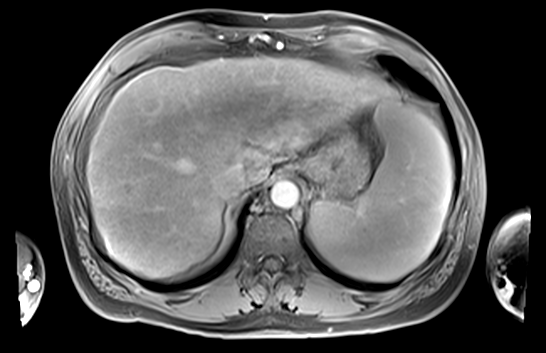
Liver MRI, transverse image.
T1 fat-sat after contrast, delayed phase.
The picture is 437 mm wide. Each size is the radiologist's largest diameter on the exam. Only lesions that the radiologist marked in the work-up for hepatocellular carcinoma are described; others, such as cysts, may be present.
{"findings": "This image shows an 18 mm segment 7 lesion. It is partly darker than the liver in the delayed phase (subtle washout). An enhancing capsule in the delayed phase was recorded for this lesion.",
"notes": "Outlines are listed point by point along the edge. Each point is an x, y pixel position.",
"position": "The outline of the lesion runs through (128, 180) (137, 180) (140, 183) (142, 190) (139, 196) (127, 196) (124, 193) (123, 185) (124, 182)."}